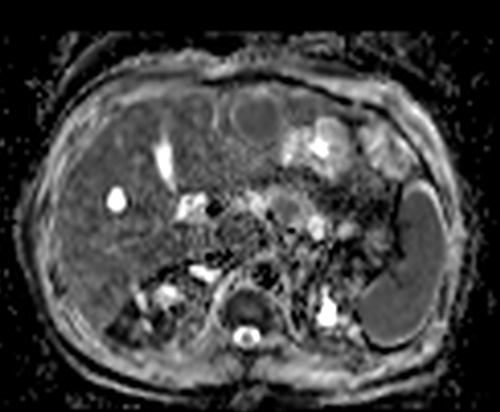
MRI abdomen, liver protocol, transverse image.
ADC map.
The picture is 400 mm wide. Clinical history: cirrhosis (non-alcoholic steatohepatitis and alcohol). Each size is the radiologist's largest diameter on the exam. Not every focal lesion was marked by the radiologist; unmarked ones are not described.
Findings: This image shows a 42 mm mass in segment III. It has a lower ADC than the liver.
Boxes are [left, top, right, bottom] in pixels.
The mass lies within [234, 97, 278, 137].